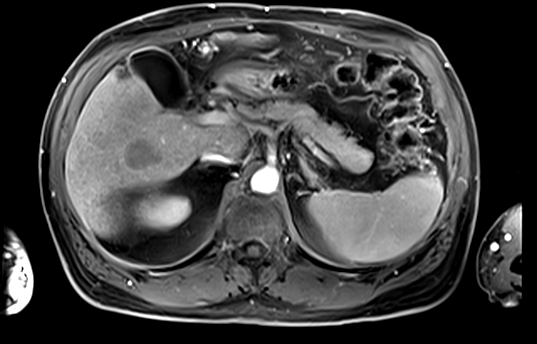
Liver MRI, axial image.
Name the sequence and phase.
Fat-suppressed T1, delayed phase.
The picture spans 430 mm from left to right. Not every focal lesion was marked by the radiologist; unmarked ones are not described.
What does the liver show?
This image shows a lesion of 34 mm in segment 5. It is darker than the liver in the delayed phase (washout). The radiologist also recorded an enhancing capsule in the delayed phase.
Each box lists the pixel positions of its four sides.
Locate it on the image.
Bounding box of the lesion: left=124, top=139, right=163, bottom=170.